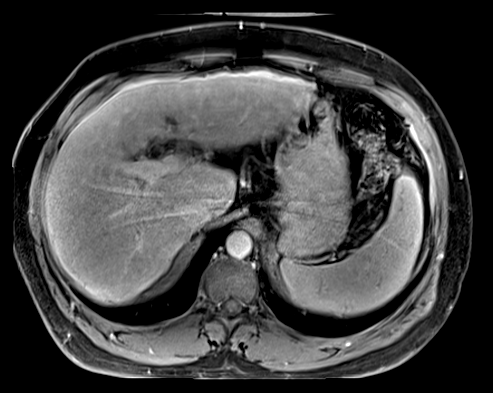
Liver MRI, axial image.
Fat-suppressed T1, delayed phase.
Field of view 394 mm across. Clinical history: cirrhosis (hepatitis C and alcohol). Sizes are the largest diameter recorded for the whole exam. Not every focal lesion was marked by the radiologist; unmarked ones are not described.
There is a lesion in segment 8. It shows subtle washout in the delayed phase. An enhancing capsule in the delayed phase was recorded for this lesion.
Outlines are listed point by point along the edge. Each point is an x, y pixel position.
The outline of the lesion runs through 95,167 104,168 109,176 111,186 106,191 86,189 82,184 84,174 88,171 89,168 92,169. With all sequences, the radiologist's category is LR-5 (definitely HCC). HCC by imaging criteria.